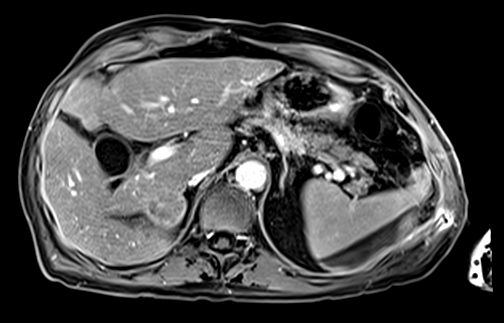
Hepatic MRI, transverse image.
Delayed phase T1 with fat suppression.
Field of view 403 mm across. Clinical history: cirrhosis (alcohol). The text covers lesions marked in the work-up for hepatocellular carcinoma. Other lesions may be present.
{"findings": "This image shows a lesion of 3.5 cm in segment VII. It is partly darker than the liver in the delayed phase (subtle washout) and has an enhancing capsule.",
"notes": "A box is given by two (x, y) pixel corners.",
"position": "The lesion lies within (148, 191)-(182, 225).", "impression": "On the whole exam it was read as LI-RADS LR-5. Biopsy showed well differentiated hepatocellular carcinoma."}